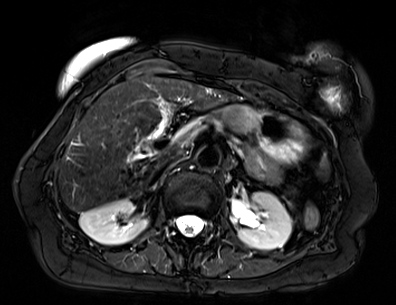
MRI of the liver, axial image.
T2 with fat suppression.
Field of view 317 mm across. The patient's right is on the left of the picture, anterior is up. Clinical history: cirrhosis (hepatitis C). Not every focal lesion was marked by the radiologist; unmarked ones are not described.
Description: This image shows a 32 mm mass in the liver. It can be seen on T2.
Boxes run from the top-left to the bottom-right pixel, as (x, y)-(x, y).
Bounding box of the mass: (223, 106)-(255, 132).
Impression: On the whole exam it was read as LR-5, definitely HCC. Tissue diagnosis: moderately differentiated HCC.